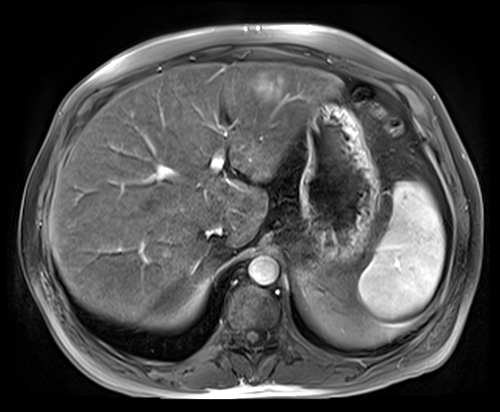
Hepatic MRI, axial image.
Fat-suppressed T1, arterial phase.
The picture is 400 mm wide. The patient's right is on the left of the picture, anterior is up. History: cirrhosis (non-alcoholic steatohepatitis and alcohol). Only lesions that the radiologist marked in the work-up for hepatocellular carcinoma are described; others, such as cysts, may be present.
FINDINGS: A 42 mm mass in segment III is seen. It is hyperenhancing in the arterial phase. It is cut away from its widest part here.
Impression: On the whole exam it was read as LR-5 (definitely HCC). Diagnosed as hepatocellular carcinoma on imaging.